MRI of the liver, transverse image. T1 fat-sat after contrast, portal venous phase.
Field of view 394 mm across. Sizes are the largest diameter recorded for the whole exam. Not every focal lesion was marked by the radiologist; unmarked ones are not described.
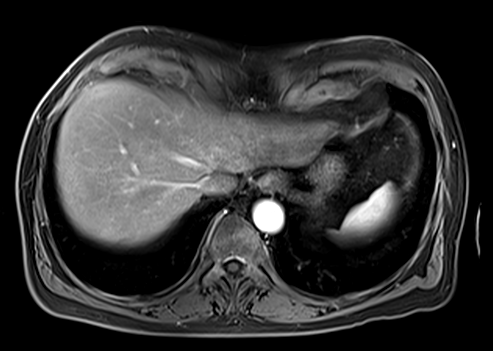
FINDINGS: 30 mm observation in segment VII. It is about isointense to the liver in the portal venous phase. The radiologist also recorded an enhancing capsule in the portal venous phase. Washout in the portal venous phase was recorded for this lesion and is subtle at most on this image.
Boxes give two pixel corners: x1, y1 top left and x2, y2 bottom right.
Position of the observation: x1=116 y1=180 x2=148 y2=204.